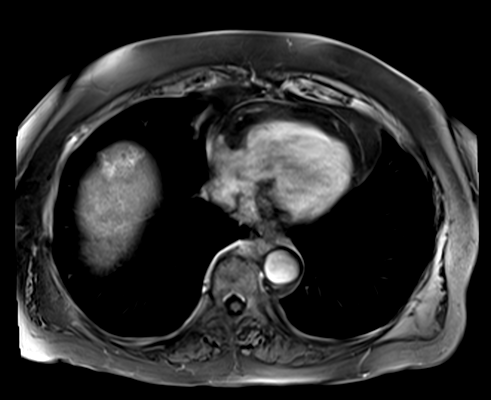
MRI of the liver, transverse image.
Fat-suppressed T1, portal venous phase.
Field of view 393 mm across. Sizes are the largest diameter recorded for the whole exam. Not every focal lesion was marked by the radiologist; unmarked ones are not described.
Description: Mass of 5.7 cm in segment VIII. It has nearly the same signal as the liver in the portal venous phase. This slice passes off its center. An enhancing capsule in the portal venous phase was recorded for this lesion. Washout in the portal venous phase was recorded for this lesion and is subtle at most on this image.
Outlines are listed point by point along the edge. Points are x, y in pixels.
Outline of the mass: 116,145 129,145 136,147 141,151 140,159 135,164 131,174 126,178 109,177 105,175 102,170 102,154.